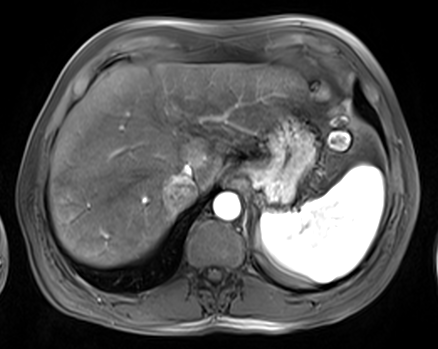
MRI abdomen, liver protocol, axial image.
Arterial phase T1 with fat suppression.
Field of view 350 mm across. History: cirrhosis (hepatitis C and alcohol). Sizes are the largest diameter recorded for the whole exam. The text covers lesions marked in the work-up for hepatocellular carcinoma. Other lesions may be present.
FINDINGS: 3.2 cm segment VII lesion. It shows arterial phase hyperenhancement.
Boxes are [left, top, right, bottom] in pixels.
Bounding box of the lesion: [163, 173, 197, 210].
Summary: On the whole exam it was read as LR-5 (definitely HCC). Biopsy showed moderately differentiated hepatocellular carcinoma.